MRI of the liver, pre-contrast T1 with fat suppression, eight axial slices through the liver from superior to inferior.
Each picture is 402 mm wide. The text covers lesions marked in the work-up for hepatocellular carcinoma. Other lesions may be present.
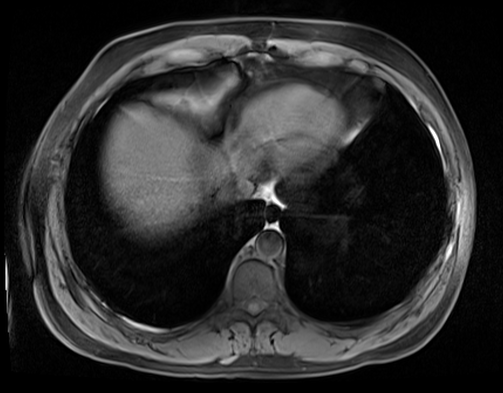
1.
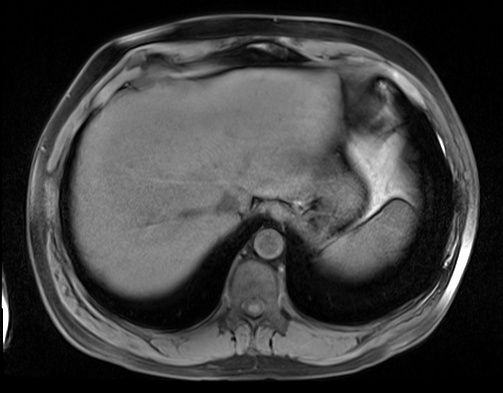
2.
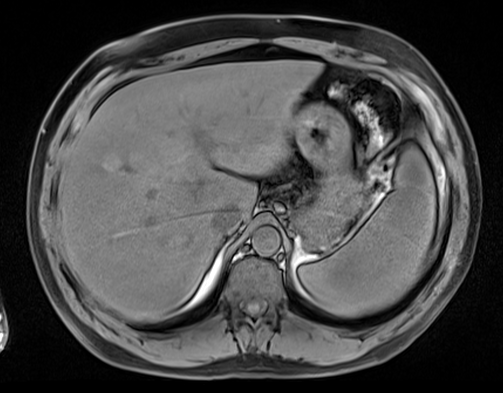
3. A 2.2 cm segment VIII lesion is slightly brighter than the liver on pre-contrast T1. A 7.0 cm lesion in segment I has low signal on pre-contrast T1.
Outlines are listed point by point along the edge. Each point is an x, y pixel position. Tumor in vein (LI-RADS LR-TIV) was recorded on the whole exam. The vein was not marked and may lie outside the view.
The outline of the lesion in segment VIII runs through (108, 150) (124, 151) (124, 163) (117, 170) (111, 171) (103, 166) (103, 161). The outline of the lesion in segment I runs through (197, 168) (207, 168) (226, 180) (231, 188) (229, 197) (226, 201) (220, 204) (202, 205) (181, 203) (174, 198) (173, 188) (177, 175) (184, 170) (194, 170).
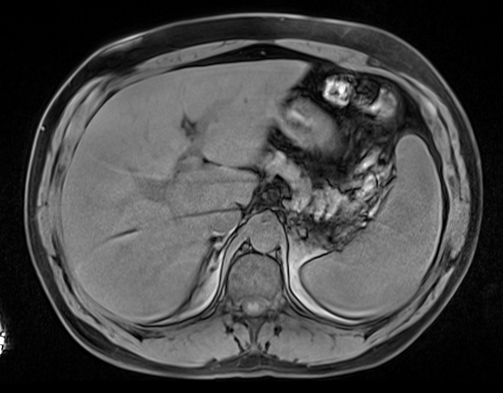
4. A lesion of 1.9 cm in segment VII has nearly the same signal as the liver on pre-contrast T1. Outline of the lesion in segment VII: (82, 263) (85, 264) (85, 274) (84, 281) (80, 282) (79, 269). The lesion in segment I is seen again. The outline of the lesion in segment I runs through (199, 168) (231, 171) (250, 178) (245, 196) (229, 200) (212, 212) (187, 212) (176, 207) (168, 199) (175, 173).
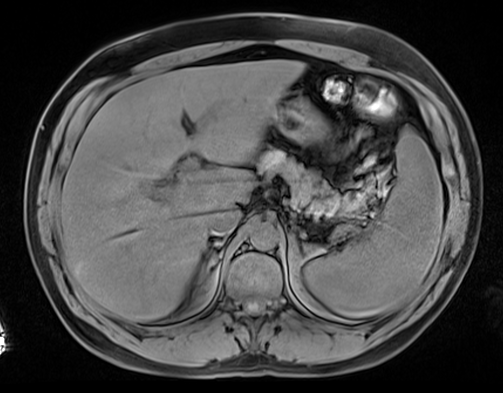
5. The lesion in segment VII is seen again. The outline of the lesion in segment VII runs through (82, 263) (86, 263) (86, 280) (83, 286) (80, 284) (78, 277) (78, 270). The lesion in segment I is seen again. The outline of the lesion in segment I runs through (204, 170) (226, 171) (246, 178) (250, 182) (250, 190) (244, 187) (241, 199) (226, 200) (211, 219) (187, 219) (179, 217) (174, 213) (173, 200) (182, 178).
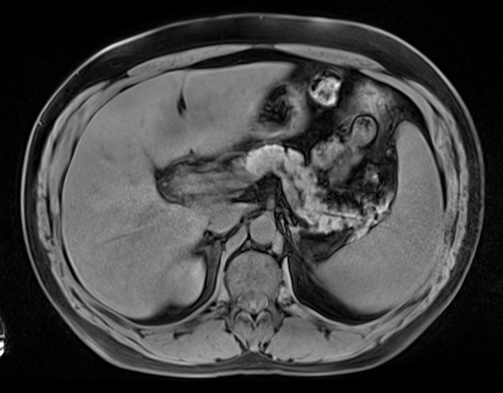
6. A 2.4 cm lesion in segment V is slightly brighter than the liver on pre-contrast T1. The outline of the lesion in segment V runs through (101, 194) (110, 200) (110, 206) (103, 210) (95, 210) (91, 206) (91, 199).
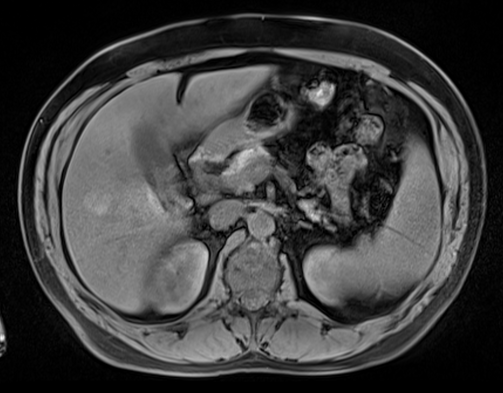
7. The lesion in segment V is seen again. The outline of the lesion in segment V runs through (95, 189) (103, 189) (110, 200) (110, 204) (104, 214) (87, 213) (85, 211) (83, 201) (86, 193).
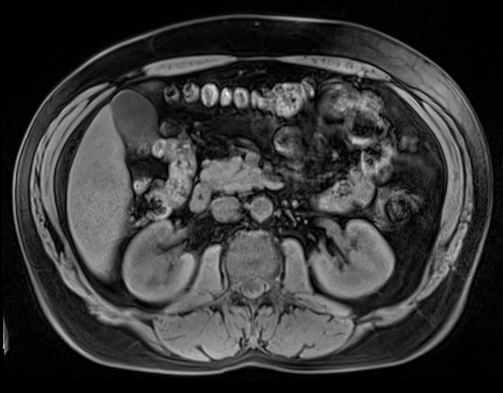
8.
Four lesions marked on this exam: 2.4 cm segment V lesion, LR-3, presumed dysplastic nodule; 7.0 cm lesion in segment I, recorded as HCC; 2.2 cm segment VIII lesion, LR-3, biopsy-proven dysplastic nodule; 1.9 cm lesion in segment VII, LR-5, biopsy-proven HCC. Recorded pattern: multiple tumors; Barcelona criteria: beyond early stage. The liver is cirrhotic. Background liver as recorded for the exam: mild cirrhotic distortion.